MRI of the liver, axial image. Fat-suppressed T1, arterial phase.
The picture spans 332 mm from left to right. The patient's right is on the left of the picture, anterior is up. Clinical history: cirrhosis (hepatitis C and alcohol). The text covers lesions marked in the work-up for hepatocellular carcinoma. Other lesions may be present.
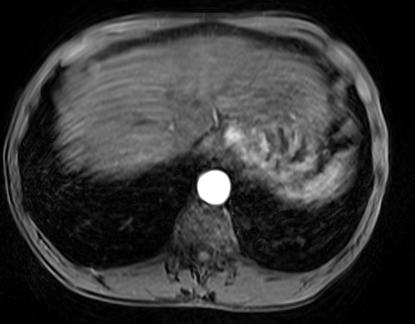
Description: This image shows a 17 mm lesion in segment 8. It is hyperintense in the arterial phase. It is cut away from its widest part here.
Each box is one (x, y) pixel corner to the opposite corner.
Bounding box of the lesion: (89, 63) to (99, 76).
Summary: On the whole exam it was read as LI-RADS LR-5. Diagnosed as hepatocellular carcinoma on imaging.